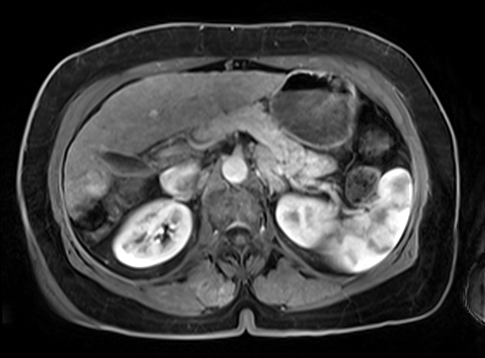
MRI of the liver, axial image.
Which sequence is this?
Fat-suppressed T1, arterial phase.
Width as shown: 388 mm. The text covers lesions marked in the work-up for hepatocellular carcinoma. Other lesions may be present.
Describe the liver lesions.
There is a 3.0 cm segment V observation. It enhances more than the liver in the arterial phase.
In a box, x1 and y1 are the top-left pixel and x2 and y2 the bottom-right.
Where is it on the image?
Position of the observation: x1=86 y1=170 x2=107 y2=198.
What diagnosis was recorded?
On the whole exam it was read as LR-5, definitely HCC. Biopsy showed well differentiated hepatocellular carcinoma.